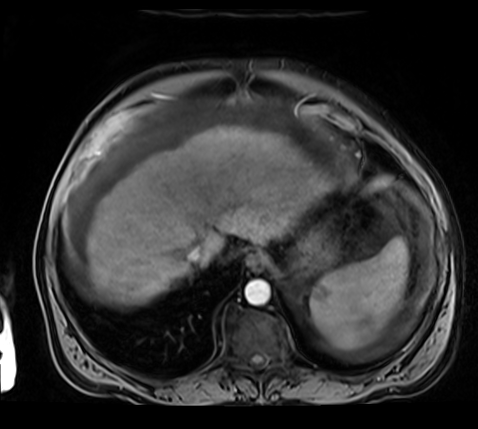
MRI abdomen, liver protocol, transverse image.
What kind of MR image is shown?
Arterial phase T1 with fat suppression.
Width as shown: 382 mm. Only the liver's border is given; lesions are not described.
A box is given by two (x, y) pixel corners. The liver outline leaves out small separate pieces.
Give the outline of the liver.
The liver lies within (88, 129)-(331, 301).